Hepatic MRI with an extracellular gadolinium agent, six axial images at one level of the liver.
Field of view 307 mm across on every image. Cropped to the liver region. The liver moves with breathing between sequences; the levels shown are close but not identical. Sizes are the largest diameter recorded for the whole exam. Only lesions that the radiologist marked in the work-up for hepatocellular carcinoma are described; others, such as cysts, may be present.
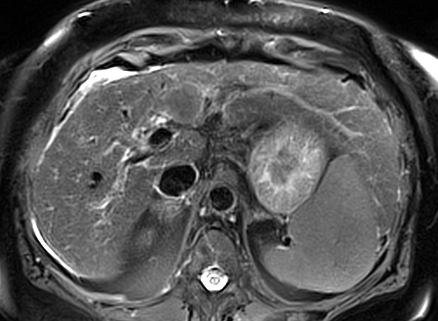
Image 1: T2 with fat suppression. A lesion of 44 mm in segment IV is visible on T2.
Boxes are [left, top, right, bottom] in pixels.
Bounding box of the lesion: [165, 85, 202, 122].
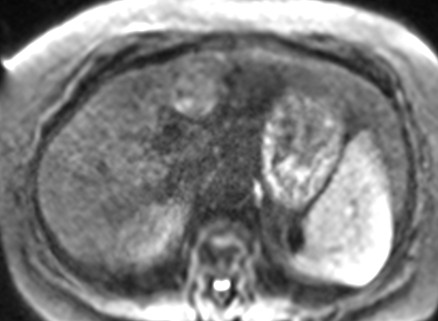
Image 2: Diffusion-weighted, high b-value, b800. The lesion is brighter than the liver on high b-value diffusion. Position of the lesion: [171, 74, 226, 118].
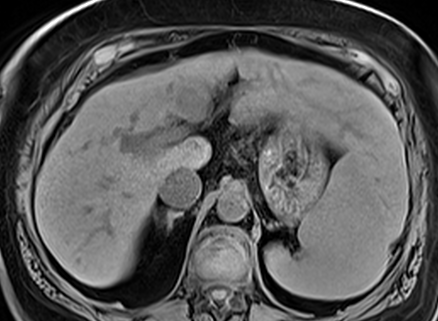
Image 3: Fat-suppressed T1 before contrast. The lesion is hypointense on pre-contrast T1. Position of the lesion: [174, 82, 207, 119].
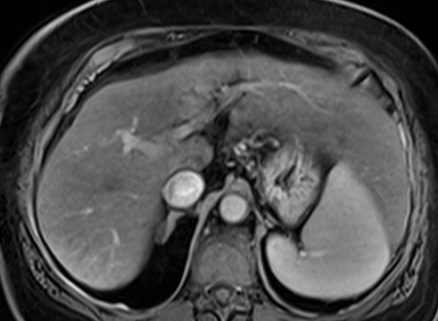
Image 4: Fat-suppressed T1, arterial phase. The lesion enhances more than the liver in the arterial phase. Position of the lesion: [173, 75, 218, 118].
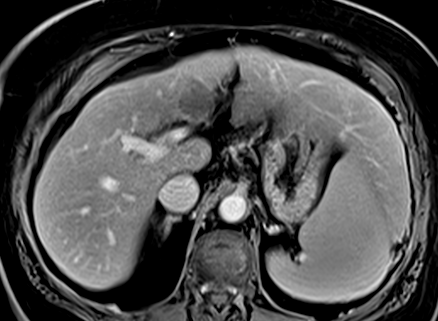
Image 5: Portal venous phase T1 with fat suppression. The lesion is darker than the liver in the portal venous phase (washout). Position of the lesion: [177, 77, 212, 121].
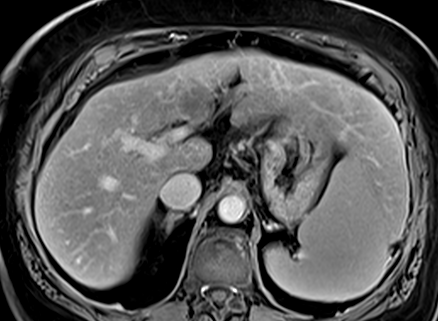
Image 6: T1 fat-sat after contrast, delayed phase. The lesion washes out in the delayed phase. The lesion lies within [177, 86, 212, 120].
Findings: An enhancing capsule was recorded for this lesion.
Summary: Lesion of 44 mm in segment IV. Major LI-RADS features recorded: arterial phase hyperenhancement, washout and an enhancing capsule. Also recorded: fat in the lesion. LR-5 (definitely HCC). Diagnosed as hepatocellular carcinoma on imaging.